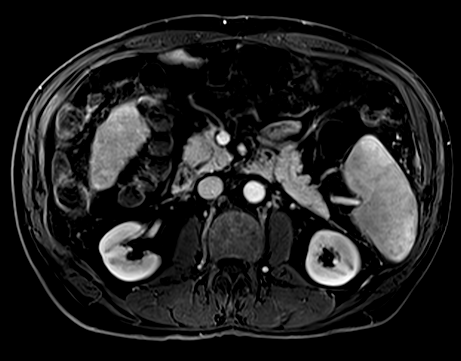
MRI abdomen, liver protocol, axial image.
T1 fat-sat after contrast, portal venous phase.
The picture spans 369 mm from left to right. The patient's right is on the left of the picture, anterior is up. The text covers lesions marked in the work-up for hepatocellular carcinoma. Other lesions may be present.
There is a 23 mm segment VI lesion. It shows subtle washout in the portal venous phase and has an enhancing capsule.
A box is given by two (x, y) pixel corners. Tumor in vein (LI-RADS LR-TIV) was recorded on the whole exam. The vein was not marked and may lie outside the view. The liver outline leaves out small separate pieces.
Bounding box of the lesion: (92, 170)-(114, 188). Recorded diagnosis: HCC.
Bounding box of the liver: (90, 102)-(149, 188).